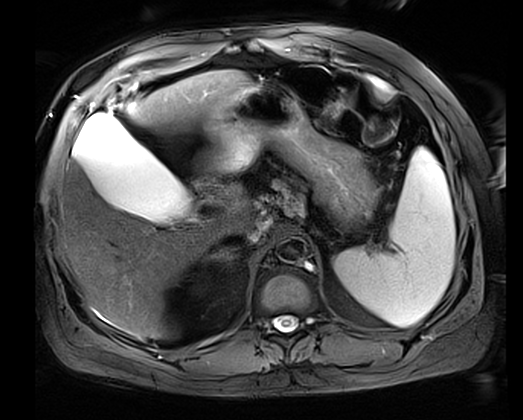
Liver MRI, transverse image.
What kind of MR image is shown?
T2 fat-sat.
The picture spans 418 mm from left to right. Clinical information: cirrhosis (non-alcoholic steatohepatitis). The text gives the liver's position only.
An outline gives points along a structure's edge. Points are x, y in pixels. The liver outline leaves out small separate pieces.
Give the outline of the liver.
Liver outline: 71,161 80,168 97,197 106,206 138,218 159,232 177,232 196,224 213,220 225,213 230,206 240,201 246,202 249,211 249,218 246,225 238,231 232,231 220,235 210,242 196,255 177,278 164,288 164,310 161,315 168,328 173,333 173,336 152,337 149,334 142,333 133,328 128,328 120,324 115,319 107,316 87,293 73,264 72,257 70,255 70,246 67,241 64,191 66,189 67,171. A separate part of the liver in this plane: 220,70 233,70 235,72 240,72 243,75 243,83 236,88 223,92 209,100 200,109 190,130 185,130 179,133 159,133 151,130 145,124 140,116 139,107 142,101 148,96 157,92 162,92 205,73 214,73.